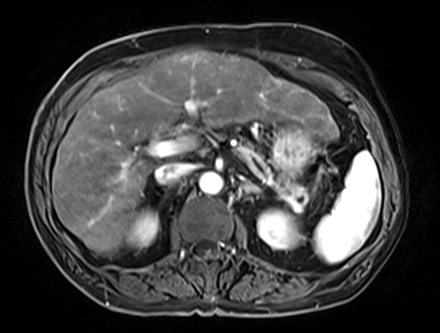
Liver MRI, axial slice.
T1 fat-sat after contrast, arterial phase.
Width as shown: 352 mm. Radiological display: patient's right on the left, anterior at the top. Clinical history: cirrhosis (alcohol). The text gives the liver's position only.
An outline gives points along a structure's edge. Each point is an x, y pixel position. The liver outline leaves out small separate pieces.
Liver outline: (183, 58) (204, 58) (245, 62) (285, 86) (310, 93) (313, 97) (318, 99) (325, 108) (335, 132) (334, 136) (328, 136) (305, 123) (285, 117) (251, 117) (237, 122) (222, 122) (219, 125) (203, 123) (200, 120) (198, 107) (191, 98) (187, 97) (184, 101) (187, 120) (185, 127) (181, 131) (171, 137) (156, 137) (145, 141) (139, 141) (131, 145) (131, 149) (139, 158) (152, 158) (153, 160) (150, 168) (135, 192) (131, 207) (121, 224) (113, 243) (103, 244) (85, 240) (66, 219) (56, 200) (56, 178) (59, 168) (60, 153) (68, 134) (79, 119) (81, 113) (101, 92) (131, 78) (145, 78) (162, 66) (174, 60).